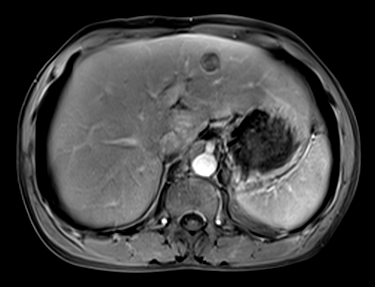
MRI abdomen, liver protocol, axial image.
T1 fat-sat after contrast, delayed phase.
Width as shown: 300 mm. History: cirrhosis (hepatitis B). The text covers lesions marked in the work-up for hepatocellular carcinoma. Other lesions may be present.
- Findings: Observation of 18 mm in segment 2. It is darker than the liver in the delayed phase (washout). The radiologist also recorded an enhancing capsule in the delayed phase.
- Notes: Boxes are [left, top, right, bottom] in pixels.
- Position: Bounding box of the observation: [200, 53, 220, 73].